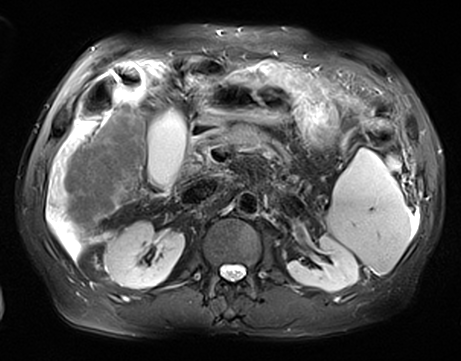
Liver MRI, axial image.
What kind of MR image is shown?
T2 with fat suppression.
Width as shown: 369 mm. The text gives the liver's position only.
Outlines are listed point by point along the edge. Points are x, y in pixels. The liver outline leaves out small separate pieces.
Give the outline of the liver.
The outline of the liver runs through 123,106 138,112 145,120 145,163 140,169 139,179 123,200 120,201 114,209 108,209 99,213 91,227 88,230 83,230 71,218 68,210 70,203 70,191 65,183 68,169 76,152 85,143 96,138 111,117.